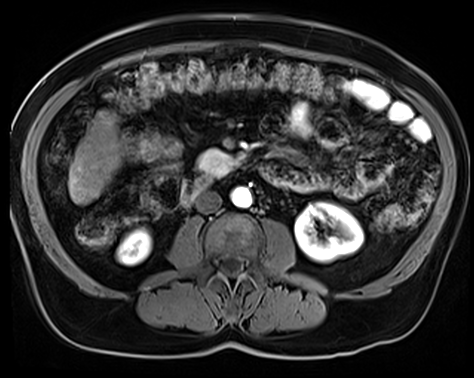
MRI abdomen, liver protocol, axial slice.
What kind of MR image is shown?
T1 fat-sat after contrast, arterial phase.
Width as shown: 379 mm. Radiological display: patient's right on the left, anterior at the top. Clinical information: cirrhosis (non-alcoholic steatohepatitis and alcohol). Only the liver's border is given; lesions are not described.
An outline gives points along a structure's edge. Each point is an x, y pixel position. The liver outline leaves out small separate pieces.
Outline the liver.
The liver's border passes through 101,123 105,123 113,128 113,140 116,147 117,159 113,168 104,178 99,195 93,196 87,202 83,202 74,193 74,170 78,163 81,147 89,139 95,127.